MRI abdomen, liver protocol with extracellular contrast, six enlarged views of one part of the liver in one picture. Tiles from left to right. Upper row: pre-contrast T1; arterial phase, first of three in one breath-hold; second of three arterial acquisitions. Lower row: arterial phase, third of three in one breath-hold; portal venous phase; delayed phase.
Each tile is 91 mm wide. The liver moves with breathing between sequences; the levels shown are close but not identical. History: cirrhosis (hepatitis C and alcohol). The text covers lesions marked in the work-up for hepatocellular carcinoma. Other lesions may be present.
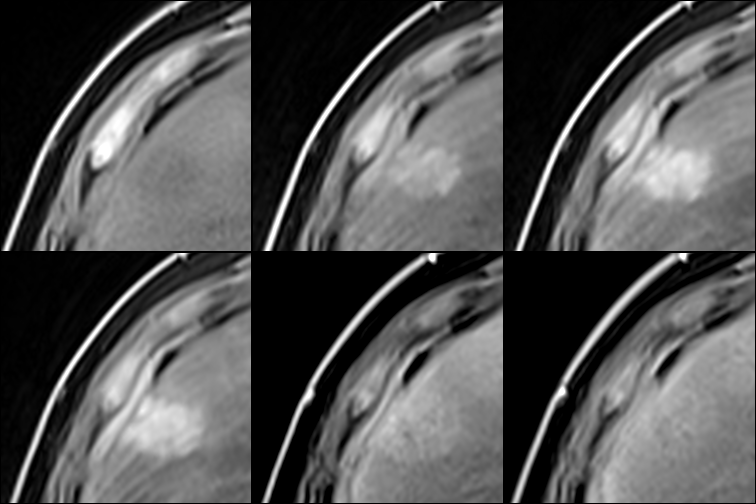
A lesion of 35 mm in segment 8 is seen. It has nearly the same signal as the liver on pre-contrast T1. It enhances more than the liver in the arterial phase. It is brighter than the liver in the portal venous phase and shows no capsule. It is brighter than the liver in the delayed phase. The radiologist also recorded washout, which is hard to see on these views.
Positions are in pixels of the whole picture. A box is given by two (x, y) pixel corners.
On the third arterial phase tile, the lesion lies within (118, 396)-(205, 458). Major features: arterial phase hyperenhancement and washout. Also recorded: fat in the lesion. LI-RADS LR-5. Biopsy showed well differentiated hepatocellular carcinoma.